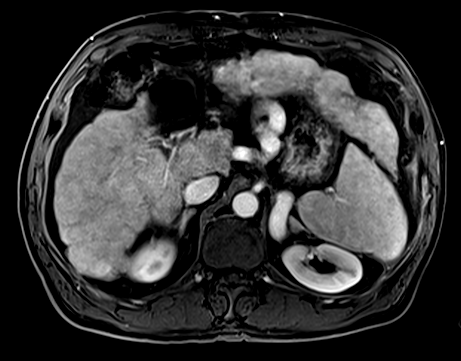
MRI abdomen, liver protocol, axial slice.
T1 fat-sat after contrast, portal venous phase.
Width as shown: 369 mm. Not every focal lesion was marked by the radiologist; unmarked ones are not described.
A 16 mm nodule in segment 7 is seen. It stays brighter than the liver in the portal venous phase (no washout) and shows no capsule.